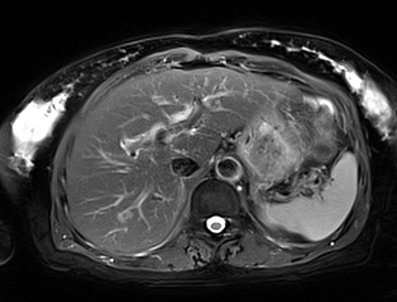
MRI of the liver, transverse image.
T2 fat-sat.
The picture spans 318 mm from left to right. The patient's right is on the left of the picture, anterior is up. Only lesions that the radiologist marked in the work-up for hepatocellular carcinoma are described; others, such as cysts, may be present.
A 14 mm segment VI nodule is seen. It is brighter than the liver on T2.
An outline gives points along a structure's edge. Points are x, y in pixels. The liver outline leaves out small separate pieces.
With all sequences, the radiologist's category is LR-M (probably or definitely malignant, not specific for HCC). Biopsy: moderately differentiated hepatocellular carcinoma.
The liver's border passes through 207,69 230,70 243,77 256,77 274,81 297,89 299,92 299,98 298,100 284,98 275,106 264,108 245,123 225,132 201,163 190,156 170,158 168,160 169,170 177,179 181,179 183,181 184,189 186,191 186,200 175,219 155,242 135,249 113,248 105,243 99,242 80,226 69,199 69,168 71,165 71,158 77,136 82,130 85,122 106,101 121,89 129,86 135,81 166,72 193,72 196,70.